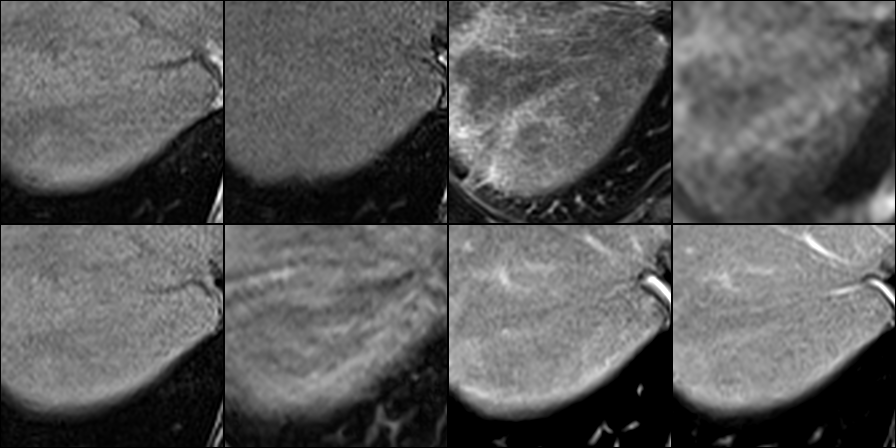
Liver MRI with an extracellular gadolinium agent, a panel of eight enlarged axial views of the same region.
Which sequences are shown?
Tiles from left to right. Upper row: in-phase T1; opposed-phase T1; fat-suppressed T2; high-b DWI. Lower row: pre-contrast T1; arterial phase; portal venous phase; delayed phase.
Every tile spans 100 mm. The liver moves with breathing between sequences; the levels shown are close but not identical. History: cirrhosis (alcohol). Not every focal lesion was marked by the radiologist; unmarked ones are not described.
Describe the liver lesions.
This patient had no HCC.